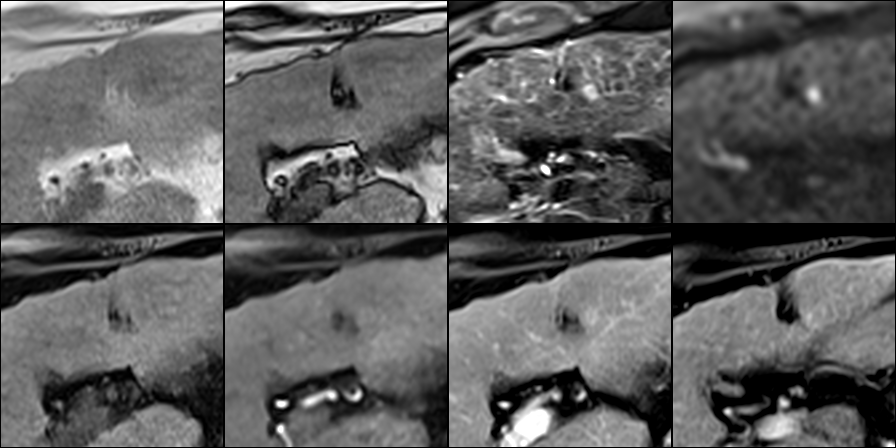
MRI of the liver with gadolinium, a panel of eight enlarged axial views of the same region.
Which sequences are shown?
Tiles from left to right. Upper row: in-phase T1; opposed-phase T1; fat-suppressed T2; high-b DWI. Lower row: pre-contrast T1; arterial phase; portal venous phase; delayed phase.
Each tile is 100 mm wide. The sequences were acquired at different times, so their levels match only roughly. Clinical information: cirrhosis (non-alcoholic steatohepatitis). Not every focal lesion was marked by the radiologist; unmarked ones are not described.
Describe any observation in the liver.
An observation of 10 mm in segment 3 is seen. It is brighter than the liver on T2. It is much brighter than the liver on high b-value diffusion. It has low signal on pre-contrast T1. It enhances slightly more than the liver in the arterial phase. It is brighter than the liver in the portal venous phase. It is about isointense to the liver in the delayed phase and is bordered by an enhancing capsule. Washout was recorded for this lesion and is subtle at most on these views.
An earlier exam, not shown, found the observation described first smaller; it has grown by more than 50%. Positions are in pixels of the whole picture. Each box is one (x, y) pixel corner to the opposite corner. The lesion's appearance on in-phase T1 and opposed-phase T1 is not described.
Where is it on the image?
Position of the observation on the portal venous phase tile: (584, 311) to (596, 323). On the arterial phase tile, the observation lies within (360, 309) to (373, 322).
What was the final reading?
Observation of 10 mm in segment 3. Major LI-RADS features recorded: arterial phase hyperenhancement, washout, an enhancing capsule and threshold growth. LI-RADS category LR-5 (definitely HCC). Diagnosed as hepatocellular carcinoma on imaging.